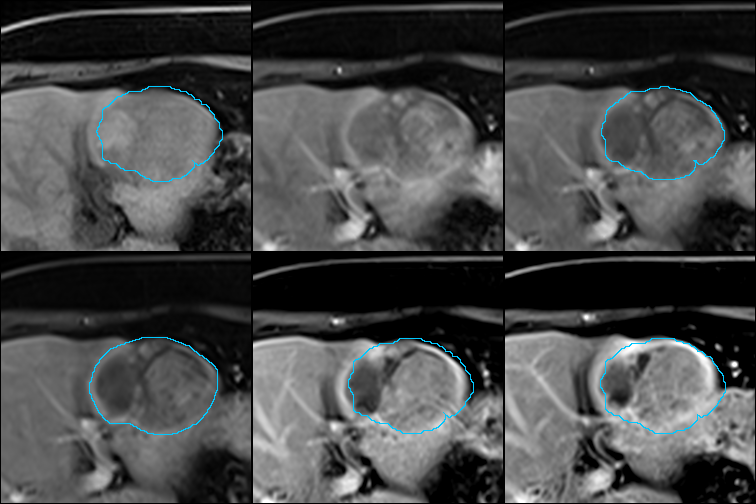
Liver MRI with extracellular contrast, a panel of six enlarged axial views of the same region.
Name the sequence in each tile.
Tiles from left to right. Upper row: pre-contrast T1; arterial phase, first of three in one breath-hold; second of three arterial acquisitions. Lower row: arterial phase, third of three in one breath-hold; portal venous phase; delayed phase.
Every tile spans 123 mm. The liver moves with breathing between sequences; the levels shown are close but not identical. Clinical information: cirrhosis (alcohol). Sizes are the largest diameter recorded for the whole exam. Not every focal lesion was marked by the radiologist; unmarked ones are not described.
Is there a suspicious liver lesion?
A lesion of 6.2 cm in segments 2 and 3 is seen. It is about isointense to the liver on pre-contrast T1. It is darker than the liver in the arterial phase. It is darker than the liver in the arterial phase. It washes out in the portal venous phase. It is partly darker than the liver in the delayed phase (subtle washout) and is bordered by an enhancing capsule. Arterial phase hyperenhancement was recorded for this lesion but is not obvious on these views.
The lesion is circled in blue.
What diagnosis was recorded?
Lesion of 6.2 cm in segments 2 and 3. Major features: arterial phase hyperenhancement, washout and an enhancing capsule. Also recorded: mosaic architecture and necrosis. LR-5 (definitely HCC). HCC by imaging criteria.